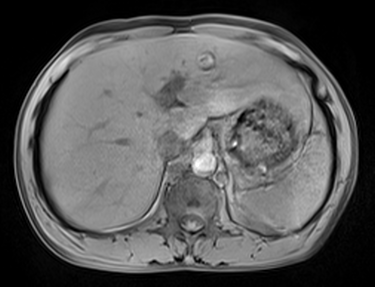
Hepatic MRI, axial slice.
Unenhanced T1 fat-sat.
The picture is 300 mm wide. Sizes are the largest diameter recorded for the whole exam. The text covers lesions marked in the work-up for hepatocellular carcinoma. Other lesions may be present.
- Findings: 18 mm nodule in segment II. It is about isointense to the liver on pre-contrast T1.